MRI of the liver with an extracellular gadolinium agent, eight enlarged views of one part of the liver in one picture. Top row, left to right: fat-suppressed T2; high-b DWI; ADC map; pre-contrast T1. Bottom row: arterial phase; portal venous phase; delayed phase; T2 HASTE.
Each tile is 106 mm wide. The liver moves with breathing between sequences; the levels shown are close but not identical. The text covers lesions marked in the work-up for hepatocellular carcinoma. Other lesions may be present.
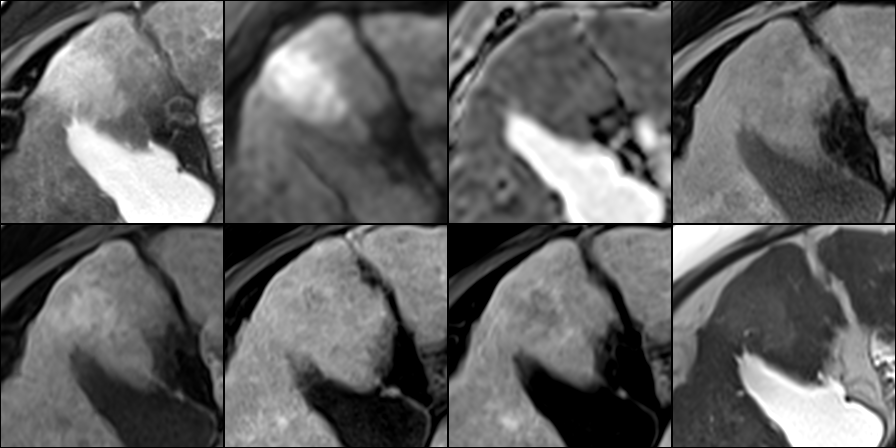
There is a lesion of 45 mm in segment IV. It has high signal on high b-value diffusion. It is hyperenhancing in the arterial phase. It is about isointense to the liver in the portal venous phase and shows no capsule. It is partly darker than the liver in the delayed phase (subtle washout). It has no correlate on the ADC map or on pre-contrast T1.
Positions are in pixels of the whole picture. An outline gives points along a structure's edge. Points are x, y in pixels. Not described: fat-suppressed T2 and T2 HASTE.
On the high-b DWI tile, the outline of the lesion runs through (287, 50) (307, 53) (323, 68) (344, 105) (339, 121) (332, 125) (319, 125) (298, 118) (279, 96) (269, 72) (269, 61) (277, 53). On the delayed phase tile, the outline of the lesion runs through (539, 284) (549, 284) (557, 290) (570, 323) (564, 341) (558, 346) (524, 343) (514, 338) (496, 315) (496, 299) (501, 292) (529, 289). Major LI-RADS features recorded: arterial phase hyperenhancement and washout. LR-5 (definitely HCC). Diagnosed as hepatocellular carcinoma on imaging.